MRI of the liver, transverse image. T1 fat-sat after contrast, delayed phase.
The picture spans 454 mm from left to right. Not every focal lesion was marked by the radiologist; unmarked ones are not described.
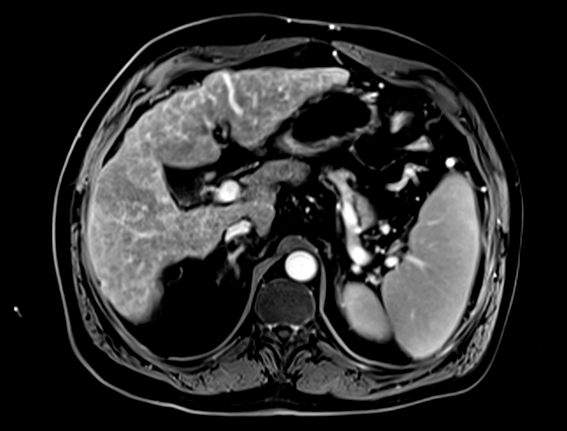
This image shows a lesion of 48 mm in segment V. It is about isointense to the liver in the delayed phase and has an enhancing capsule. This slice passes off its center. Washout in the delayed phase was recorded for this lesion and is subtle at most on this image.
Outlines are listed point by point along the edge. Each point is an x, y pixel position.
The outline of the lesion runs through (144, 157) (155, 161) (160, 168) (160, 178) (156, 183) (152, 185) (138, 185) (136, 183) (132, 183) (126, 175) (126, 169) (128, 165) (137, 159). On the whole exam it was read as LI-RADS category LR-5 (definitely HCC). Biopsy: well differentiated hepatocellular carcinoma.